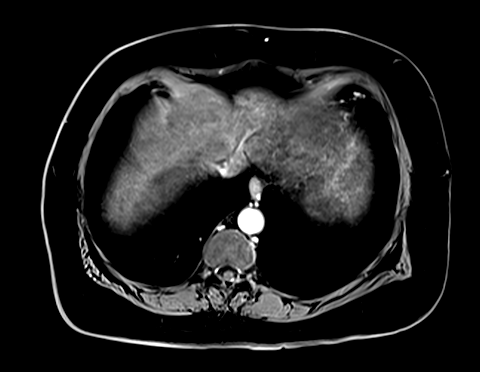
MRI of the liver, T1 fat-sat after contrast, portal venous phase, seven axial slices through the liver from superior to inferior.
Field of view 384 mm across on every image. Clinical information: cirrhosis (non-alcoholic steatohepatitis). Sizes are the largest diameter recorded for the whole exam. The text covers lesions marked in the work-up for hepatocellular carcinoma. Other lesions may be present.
Image 1 of 7
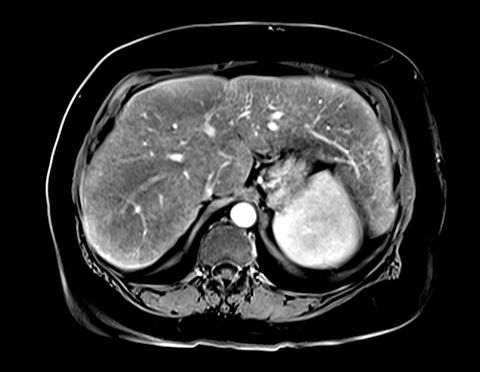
Image 2 of 7
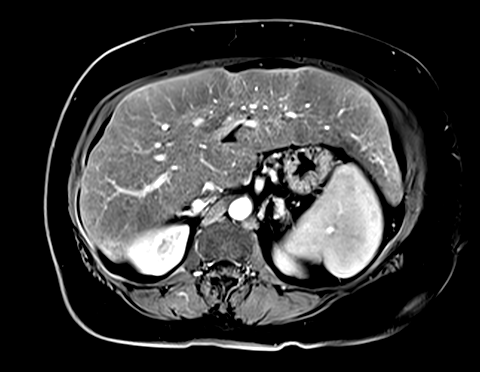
Image 3 of 7
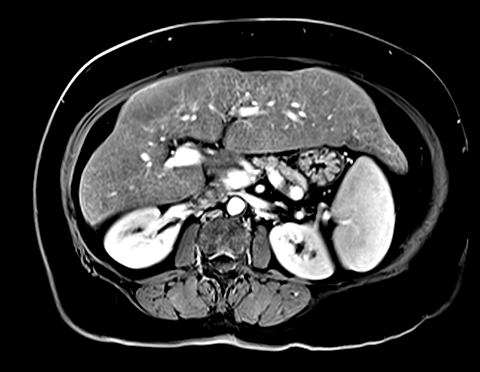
Image 4 of 7
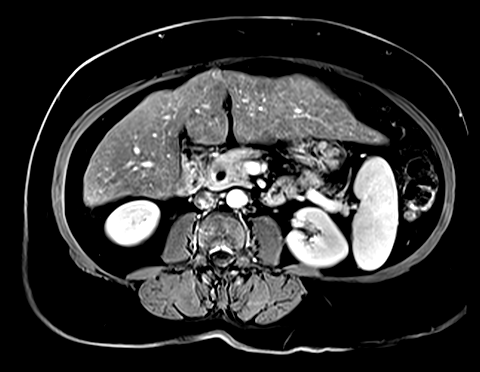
Image 5 of 7
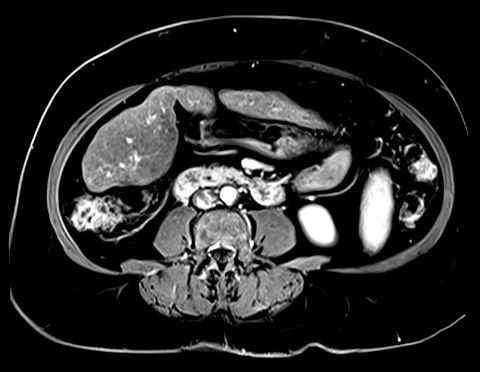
Image 6 of 7
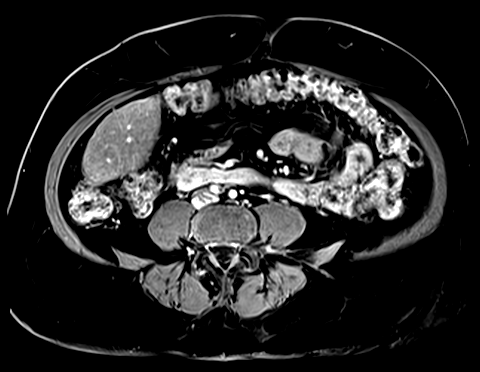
Image 7 of 7
- Impression: No hepatocellular carcinoma was diagnosed in this patient.